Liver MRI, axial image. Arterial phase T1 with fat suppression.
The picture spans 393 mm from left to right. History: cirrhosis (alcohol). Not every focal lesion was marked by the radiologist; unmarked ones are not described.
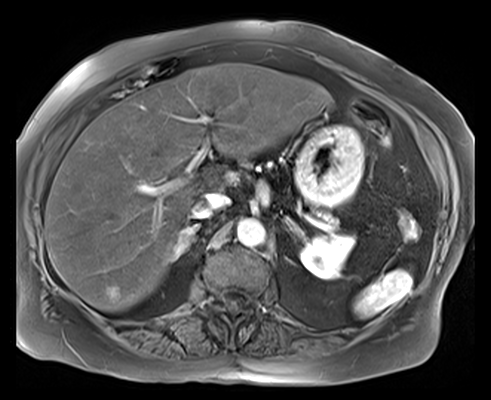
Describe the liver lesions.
1.6 cm lesion in segment 7. It shows arterial phase hyperenhancement.
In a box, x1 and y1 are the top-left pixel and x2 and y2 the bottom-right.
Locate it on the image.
Bounding box of the lesion: x1=107 y1=286 x2=119 y2=303.